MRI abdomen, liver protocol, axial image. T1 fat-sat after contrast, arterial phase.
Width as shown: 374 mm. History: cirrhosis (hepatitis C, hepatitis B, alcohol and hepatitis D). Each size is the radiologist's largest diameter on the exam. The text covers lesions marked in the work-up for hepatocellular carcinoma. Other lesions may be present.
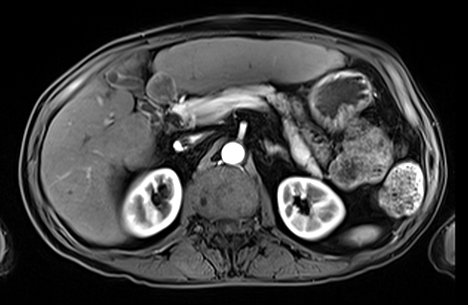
A 26 mm lesion in segment 3 is seen. It is darker than the liver in the arterial phase. The radiologist also recorded arterial phase hyperenhancement, which is hard to see on this image.
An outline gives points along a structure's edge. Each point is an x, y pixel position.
Outline of the lesion: 157,72 168,74 174,80 178,89 178,95 175,101 170,103 160,103 150,98 145,92 145,86 148,80.